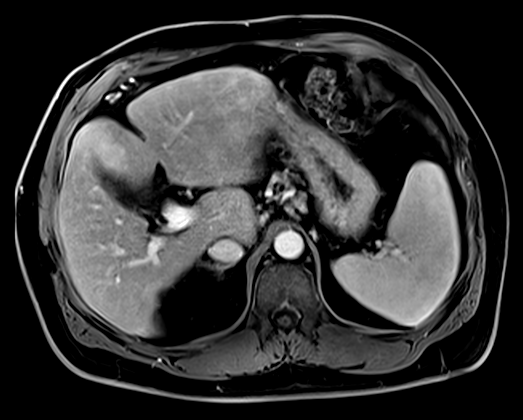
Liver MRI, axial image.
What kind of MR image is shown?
Fat-suppressed T1, portal venous phase.
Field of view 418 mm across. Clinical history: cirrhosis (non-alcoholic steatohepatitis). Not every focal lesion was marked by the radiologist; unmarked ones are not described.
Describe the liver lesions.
This image shows a mass of 32 mm in segment 4. It remains hyperintense to the liver in the portal venous phase without washout.
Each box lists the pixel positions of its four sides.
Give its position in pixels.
Bounding box of the mass: left=97, top=143, right=126, bottom=171.
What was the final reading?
With all sequences, the radiologist's category is LR-5, definitely HCC. Diagnosed as hepatocellular carcinoma on imaging.